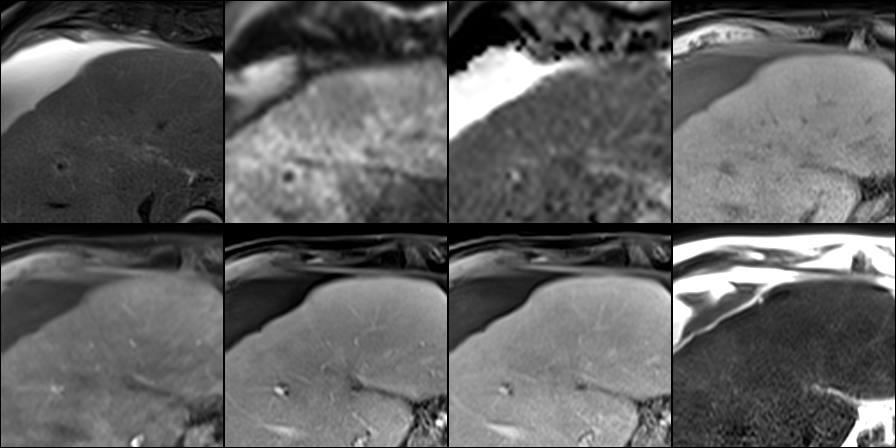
Hepatic MRI with an extracellular gadolinium agent, a panel of eight enlarged axial views of the same region.
Tiles from left to right. Upper row: fat-suppressed T2; high-b DWI; ADC map; pre-contrast T1. Lower row: arterial phase; portal venous phase; delayed phase; T2 HASTE.
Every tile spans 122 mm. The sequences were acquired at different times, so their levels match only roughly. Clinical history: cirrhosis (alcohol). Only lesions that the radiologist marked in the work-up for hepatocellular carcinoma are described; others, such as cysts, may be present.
{"impression": "This patient had no HCC."}